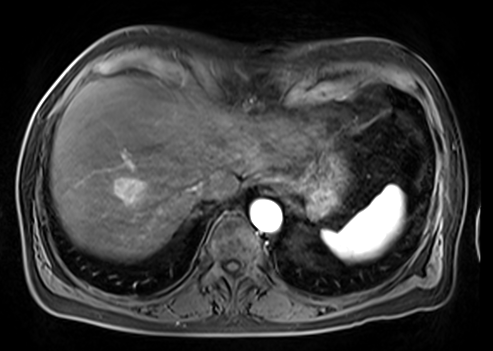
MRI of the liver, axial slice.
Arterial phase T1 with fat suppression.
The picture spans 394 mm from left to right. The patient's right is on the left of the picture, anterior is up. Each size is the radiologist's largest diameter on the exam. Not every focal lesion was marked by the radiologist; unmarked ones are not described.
Observation of 30 mm in segment 7. It shows arterial phase hyperenhancement.
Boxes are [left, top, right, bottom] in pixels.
Position of the observation: [116, 181, 147, 202]. On the whole exam it was read as LR-5 (definitely HCC). Tissue diagnosis: poorly differentiated HCC.